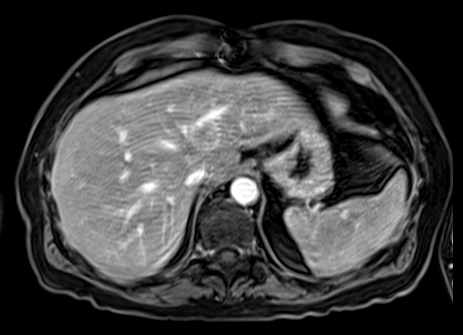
Hepatic MRI, axial image.
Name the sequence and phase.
Fat-suppressed T1, delayed phase.
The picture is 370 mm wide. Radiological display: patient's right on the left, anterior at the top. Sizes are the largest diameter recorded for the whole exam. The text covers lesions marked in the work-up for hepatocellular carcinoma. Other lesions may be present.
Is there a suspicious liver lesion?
This image shows a lesion in segments II and IV. It is about isointense to the liver in the delayed phase. The radiologist also recorded an enhancing capsule in the delayed phase. Washout in the delayed phase was recorded for this lesion and is subtle at most on this image.
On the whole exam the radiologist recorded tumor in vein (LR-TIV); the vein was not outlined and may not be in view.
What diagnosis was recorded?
Biopsy: well differentiated hepatocellular carcinoma.